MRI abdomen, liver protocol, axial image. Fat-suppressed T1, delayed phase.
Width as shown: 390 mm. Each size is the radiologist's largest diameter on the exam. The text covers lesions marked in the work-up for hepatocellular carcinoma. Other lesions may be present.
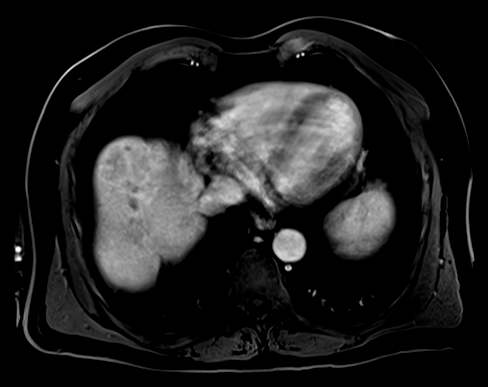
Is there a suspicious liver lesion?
An observation of 70 mm in segment 8 is seen. It has nearly the same signal as the liver in the delayed phase. An enhancing capsule in the delayed phase was recorded for this lesion. Washout in the delayed phase was recorded for this lesion and is subtle at most on this image.
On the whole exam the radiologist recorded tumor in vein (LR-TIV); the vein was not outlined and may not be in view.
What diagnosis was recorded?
Recorded diagnosis: HCC.